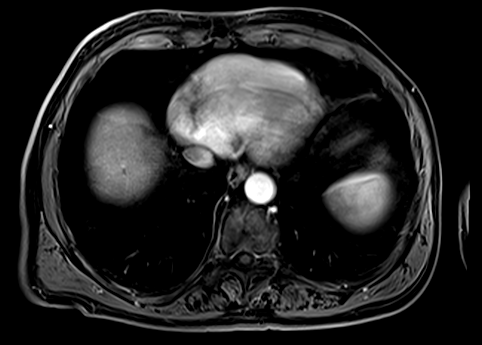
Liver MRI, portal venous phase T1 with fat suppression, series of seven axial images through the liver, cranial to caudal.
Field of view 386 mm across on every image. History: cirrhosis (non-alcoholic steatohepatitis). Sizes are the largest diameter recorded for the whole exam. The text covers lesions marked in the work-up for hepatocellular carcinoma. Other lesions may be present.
Image 1 of 7
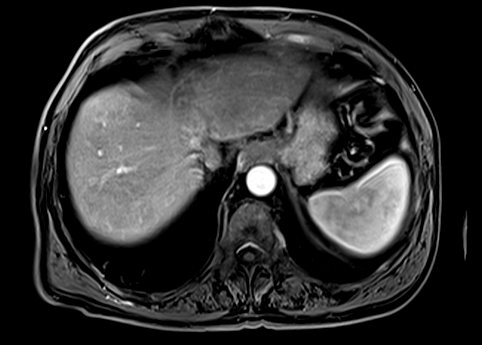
Image 2 of 7
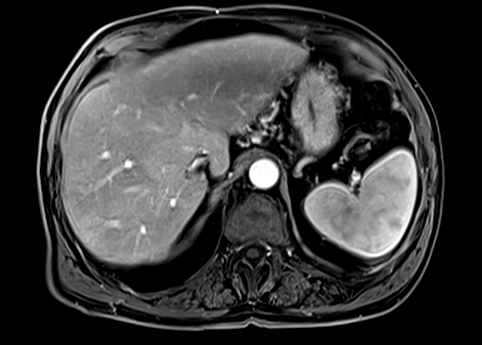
Image 3 of 7
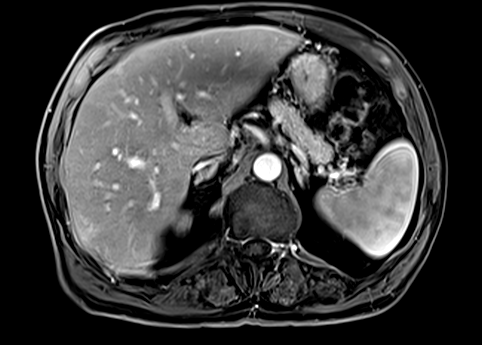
Image 4 of 7
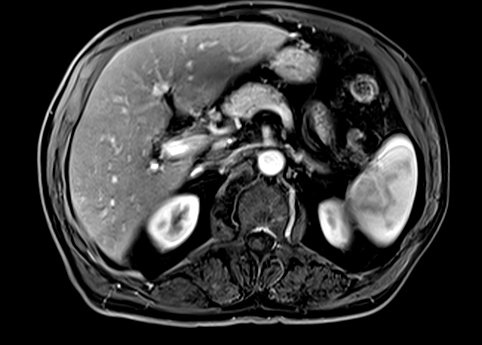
Image 5 of 7
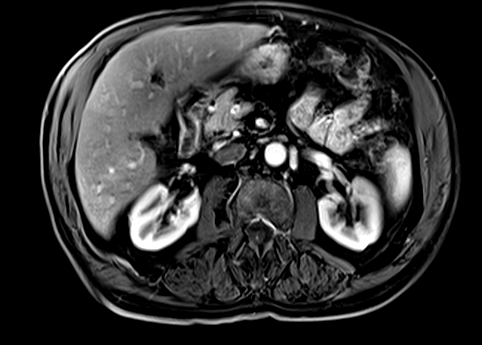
Image 6 of 7
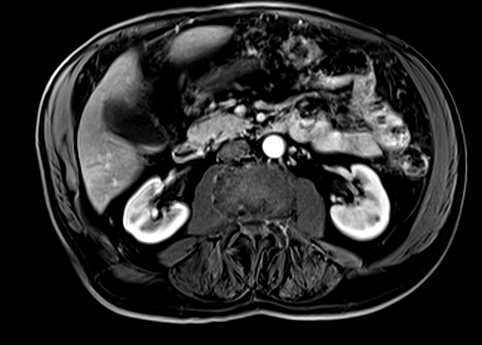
Image 7 of 7
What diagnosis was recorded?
No hepatocellular carcinoma was diagnosed in this patient.